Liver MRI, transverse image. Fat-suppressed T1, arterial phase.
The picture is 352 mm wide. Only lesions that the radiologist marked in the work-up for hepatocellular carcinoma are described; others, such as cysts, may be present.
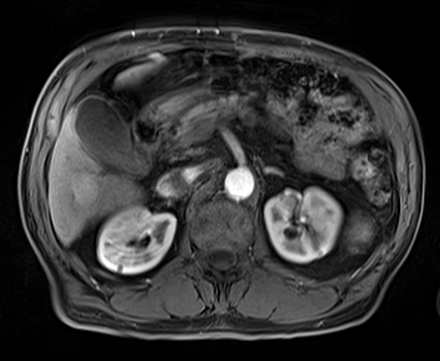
This image shows a 3.0 cm mass in segment 5. It shows arterial phase hyperenhancement.
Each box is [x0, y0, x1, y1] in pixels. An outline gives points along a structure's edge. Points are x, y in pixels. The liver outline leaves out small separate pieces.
The mass lies within [72, 173, 98, 208]. Reading of the full exam: LI-RADS category LR-5 (definitely HCC). Diagnosed as hepatocellular carcinoma on imaging.
Liver outline: 71,111 71,137 79,150 89,158 95,170 102,177 132,185 137,189 137,191 133,196 124,199 120,203 100,211 87,214 67,237 63,237 54,215 53,179 60,139 66,120. A separate part of the liver in this plane: 152,65 154,65 153,69 150,71 135,74 125,80 118,79 131,69.